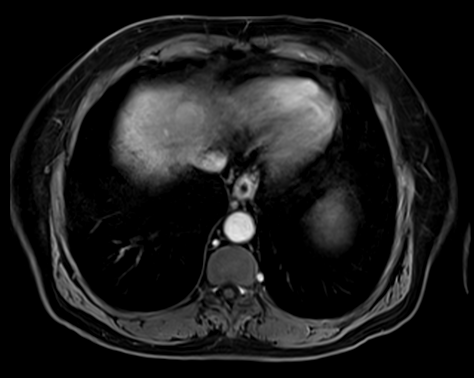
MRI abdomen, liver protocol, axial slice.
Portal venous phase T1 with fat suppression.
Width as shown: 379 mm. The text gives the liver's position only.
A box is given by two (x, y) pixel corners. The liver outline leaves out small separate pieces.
Bounding box of the liver: (115, 87)-(217, 181).